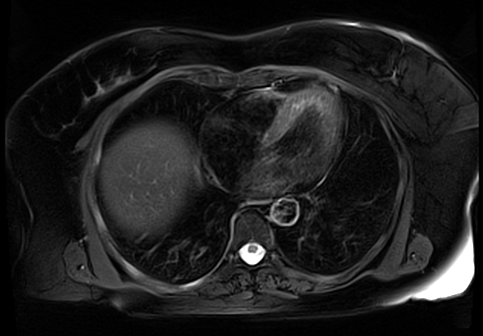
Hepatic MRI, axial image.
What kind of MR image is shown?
T2 fat-sat.
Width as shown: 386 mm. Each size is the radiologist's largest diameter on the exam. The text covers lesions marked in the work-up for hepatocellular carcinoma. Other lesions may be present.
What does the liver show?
This patient had no HCC. Chronic liver disease without cirrhosis.
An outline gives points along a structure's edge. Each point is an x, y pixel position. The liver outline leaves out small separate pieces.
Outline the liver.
The outline of the liver runs through 155,122 173,125 185,134 185,139 188,142 193,159 193,179 182,207 172,220 152,231 133,231 121,226 113,218 104,200 104,164 109,151 124,136 138,128 145,127.